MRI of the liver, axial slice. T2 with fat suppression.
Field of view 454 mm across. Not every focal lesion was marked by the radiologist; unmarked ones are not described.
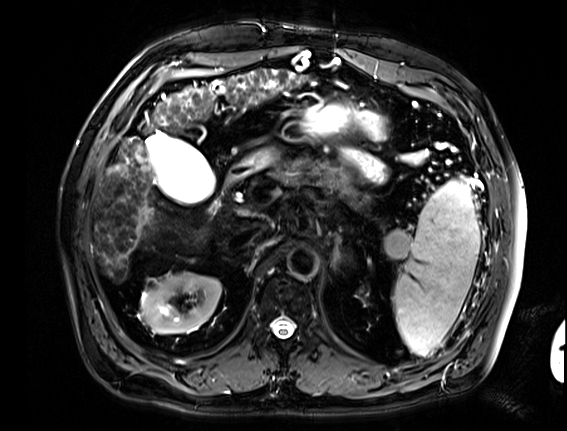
48 mm segment V observation. It is mildly hyperintense on T2.
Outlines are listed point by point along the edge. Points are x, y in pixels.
Outline of the observation: (137, 145) (141, 146) (142, 153) (149, 163) (149, 168) (146, 171) (128, 178) (117, 174) (107, 174) (107, 169) (111, 166) (119, 163) (128, 166) (134, 158). Reading of the full exam: LR-5 (definitely HCC). Biopsy: well differentiated hepatocellular carcinoma.